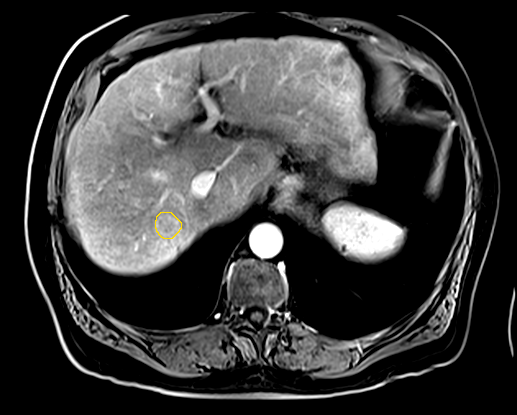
Liver MRI, axial slice.
Delayed phase T1 with fat suppression.
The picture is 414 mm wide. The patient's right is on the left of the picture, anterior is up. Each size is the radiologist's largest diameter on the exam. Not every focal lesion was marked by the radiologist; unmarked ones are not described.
There is a lesion of 28 mm in segment 7. It is about isointense to the liver in the delayed phase. It is cut away from its widest part here. The radiologist also recorded washout in the delayed phase, which is at most subtle on this image.
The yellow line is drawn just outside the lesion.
With all sequences, the radiologist's category is LI-RADS category LR-5 (definitely HCC). Tissue diagnosis: well differentiated HCC.